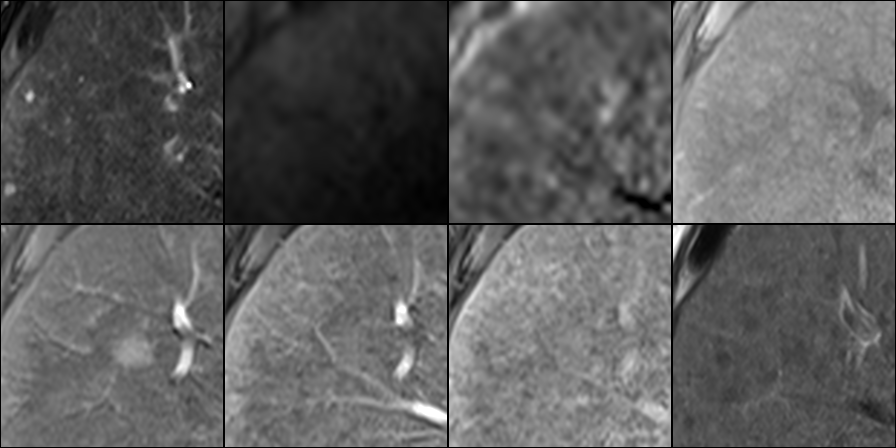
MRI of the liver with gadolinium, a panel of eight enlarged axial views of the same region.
Top row, left to right: fat-suppressed T2; high-b DWI; ADC map; pre-contrast T1. Bottom row: arterial phase; portal venous phase; delayed phase; T2 HASTE.
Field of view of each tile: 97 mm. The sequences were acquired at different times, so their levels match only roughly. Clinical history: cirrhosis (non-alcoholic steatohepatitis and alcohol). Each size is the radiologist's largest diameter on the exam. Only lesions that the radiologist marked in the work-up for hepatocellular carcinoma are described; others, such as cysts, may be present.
- Findings: There is an observation of 1.7 cm in segment 8. It has nearly the same signal as the liver on pre-contrast T1. It is hyperenhancing in the arterial phase. It cannot be told from the liver on T2, on high b-value diffusion, on the ADC map, in the portal venous phase or in the delayed phase. There is no restricted diffusion.
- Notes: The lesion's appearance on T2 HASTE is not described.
- Impression: Observation of 1.7 cm in segment 8. LR-3 (intermediate probability of malignancy). Recorded as a presumed dysplastic nodule; not diagnosed as HCC.